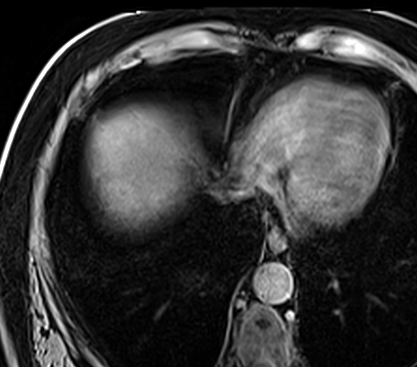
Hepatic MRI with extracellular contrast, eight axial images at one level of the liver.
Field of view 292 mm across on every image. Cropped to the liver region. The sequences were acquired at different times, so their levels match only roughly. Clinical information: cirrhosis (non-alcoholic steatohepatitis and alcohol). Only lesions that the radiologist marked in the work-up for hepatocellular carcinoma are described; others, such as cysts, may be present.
1. Fat-suppressed T1 before contrast. The 19 mm segment 8 lesion has no correlate on pre-contrast T1.
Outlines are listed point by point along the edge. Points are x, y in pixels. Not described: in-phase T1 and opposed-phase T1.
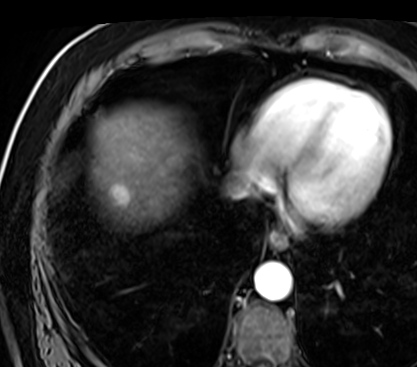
2. Arterial phase T1 with fat suppression. The lesion shows arterial phase hyperenhancement. Outline of the lesion: 117,186 123,186 127,190 129,196 128,205 117,206 114,204 113,196 110,191.
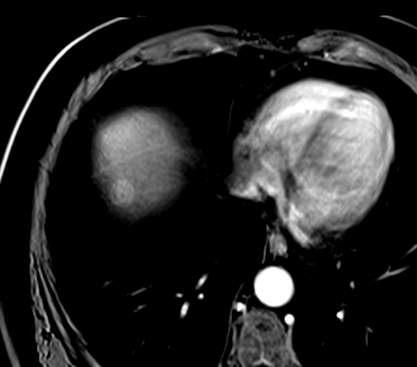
3. Portal venous phase T1 with fat suppression. The lesion is brighter than the liver in the portal venous phase and has no enhancing capsule. Outline of the lesion: 122,180 125,180 131,186 132,196 127,204 120,206 114,203 114,186 116,182.
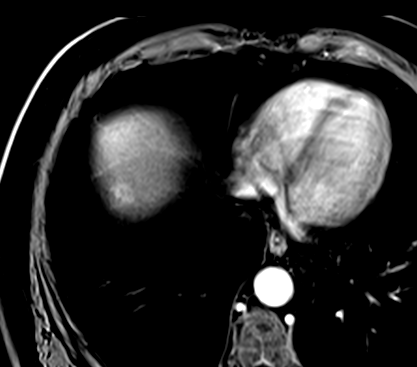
4. Fat-suppressed T1, delayed phase. The lesion is brighter than the liver in the delayed phase. Outline of the lesion: 112,186 126,186 130,190 133,200 120,206 112,205 110,201 110,188.
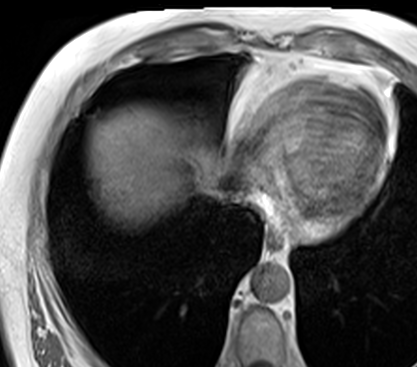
5. In-phase T1.
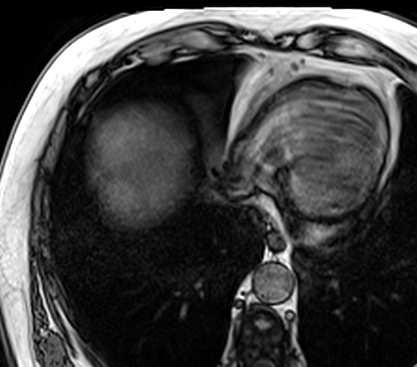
6. T1 out-of-phase.
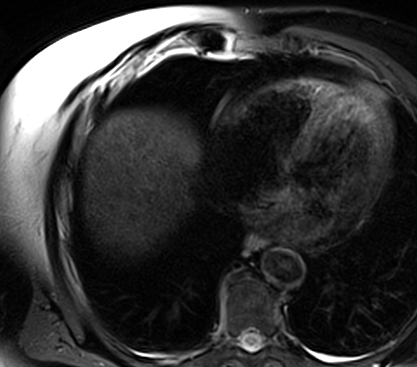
7. Fat-suppressed T2. The lesion has no correlate on T2.
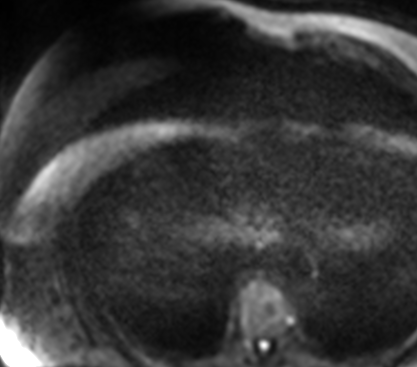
8. Diffusion-weighted, high b-value (b = 800 s/mm²). The lesion is not visible on high b-value diffusion.
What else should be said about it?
Washout was recorded for this lesion but is not obvious on these images.
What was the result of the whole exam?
19 mm segment 8 lesion. LR-4 (probably HCC). The major features alone would give LR-5; the radiologist chose one step lower. The radiologist's working diagnosis was a dysplastic nodule.